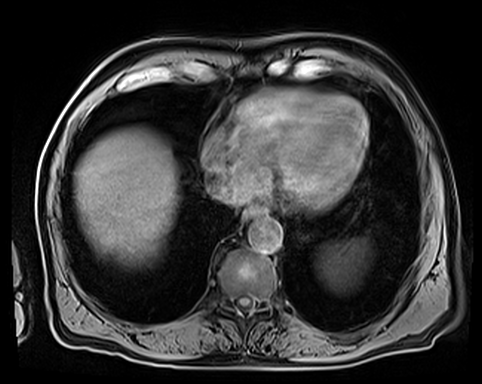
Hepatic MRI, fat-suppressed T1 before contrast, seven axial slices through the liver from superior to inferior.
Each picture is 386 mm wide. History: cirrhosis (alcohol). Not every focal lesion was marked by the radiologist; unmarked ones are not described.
(1/7)
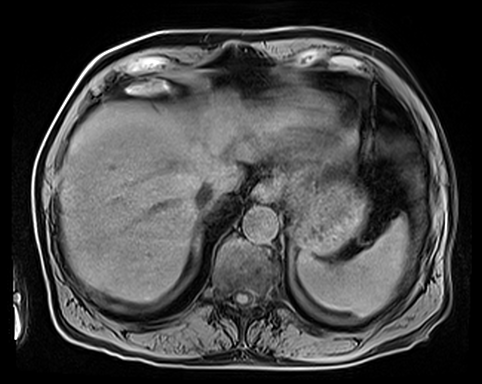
(2/7)
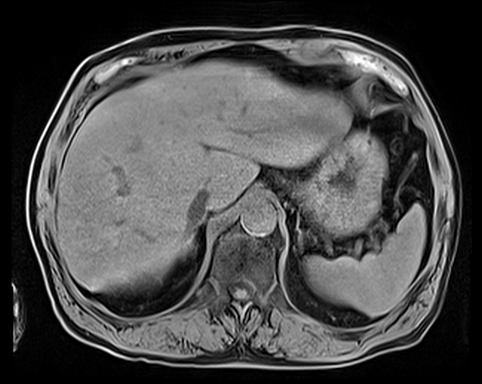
(3/7)
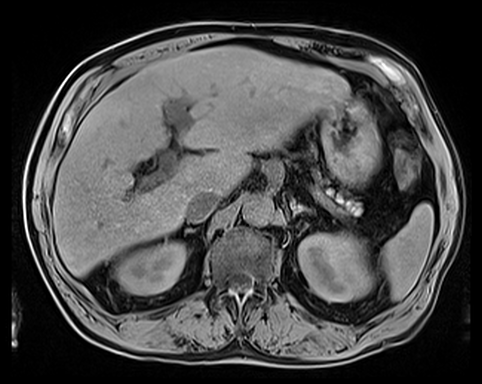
(4/7)
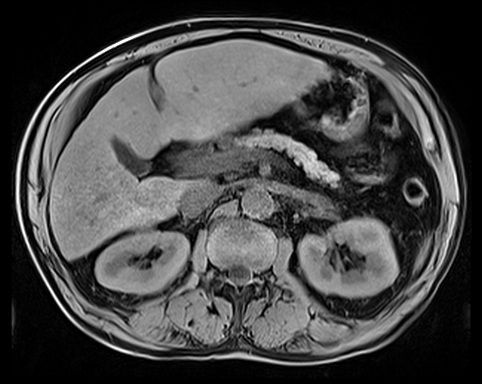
(5/7)
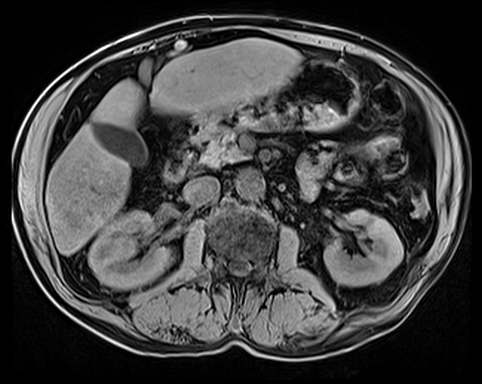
(6/7)
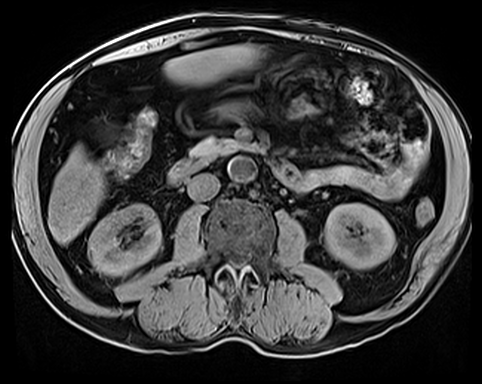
(7/7)
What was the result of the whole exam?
No HCC was found on this exam.